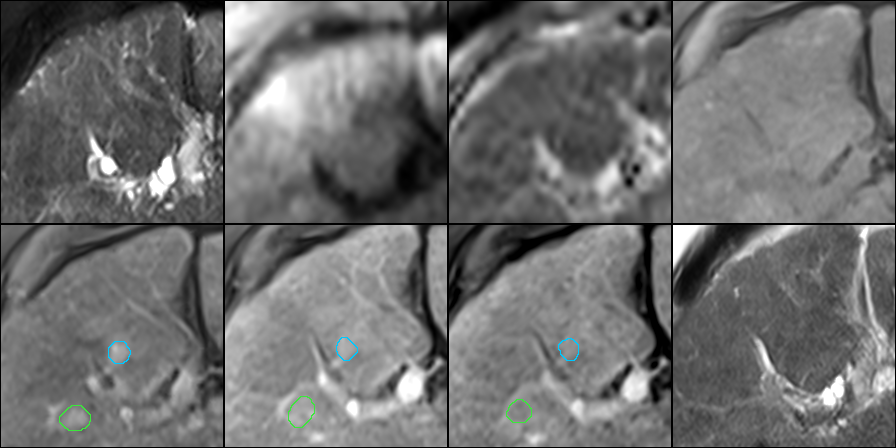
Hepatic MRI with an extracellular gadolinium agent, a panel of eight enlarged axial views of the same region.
Tiles from left to right. Upper row: fat-suppressed T2; high-b DWI; ADC map; pre-contrast T1. Lower row: arterial phase; portal venous phase; delayed phase; T2 HASTE.
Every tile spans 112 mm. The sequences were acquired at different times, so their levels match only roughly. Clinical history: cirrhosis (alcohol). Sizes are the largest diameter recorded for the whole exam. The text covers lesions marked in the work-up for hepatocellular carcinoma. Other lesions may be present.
Reading: This image shows a 15 mm segment 4 lesion. It is hyperenhancing in the arterial phase. It stays brighter than the liver in the portal venous phase (no washout) and shows no capsule. It is about isointense to the liver in the delayed phase. It has no correlate on high b-value diffusion, on the ADC map or on pre-contrast T1. Washout in the delayed phase was recorded for this lesion and is subtle at most on these views. There is no restricted diffusion. It is cut away from its widest part on these views.
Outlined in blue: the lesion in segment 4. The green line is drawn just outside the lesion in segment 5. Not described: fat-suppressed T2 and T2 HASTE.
Conclusion: 15 mm segment 4 lesion. LI-RADS category LR-4 (probably HCC). The major features alone would give LR-5; the radiologist chose one step lower. The radiologist's working diagnosis was a dysplastic nodule. Also in view: a lesion of 14 mm in segment 5 (LR-5, HCC by imaging).